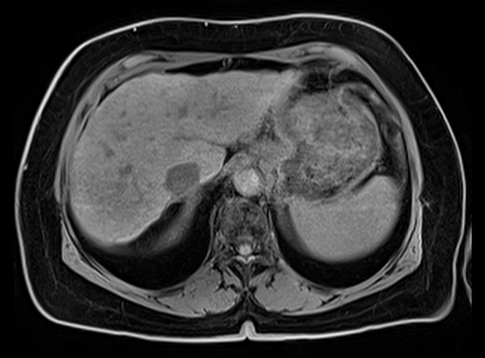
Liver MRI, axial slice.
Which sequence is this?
Pre-contrast T1 with fat suppression.
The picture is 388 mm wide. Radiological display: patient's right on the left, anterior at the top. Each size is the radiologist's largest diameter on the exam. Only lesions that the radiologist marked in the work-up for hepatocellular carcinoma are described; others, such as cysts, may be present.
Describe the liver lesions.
This image shows a 16 mm observation in segment IV. It is slightly brighter than the liver on pre-contrast T1.
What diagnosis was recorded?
On the whole exam it was read as LI-RADS LR-3. Recorded as a presumed dysplastic nodule; not diagnosed as HCC.